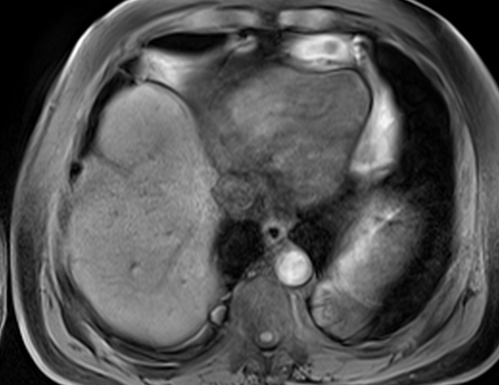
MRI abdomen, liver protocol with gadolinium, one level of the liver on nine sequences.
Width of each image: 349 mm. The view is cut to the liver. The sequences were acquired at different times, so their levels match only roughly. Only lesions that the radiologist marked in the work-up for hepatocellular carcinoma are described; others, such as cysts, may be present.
Image 1: Unenhanced T1 fat-sat.
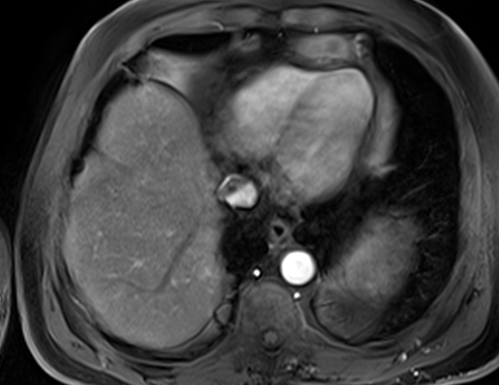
Image 2: Fat-suppressed T1, arterial phase.
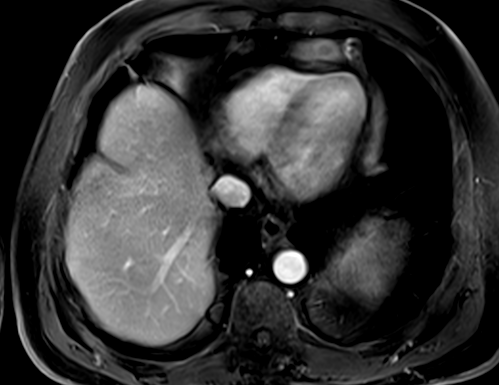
Image 3: T1 fat-sat after contrast, portal venous phase.
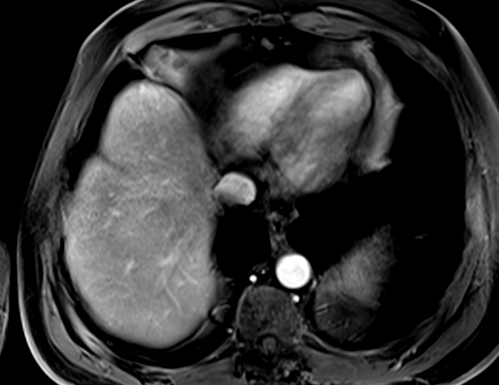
Image 4: Fat-suppressed T1, delayed phase.
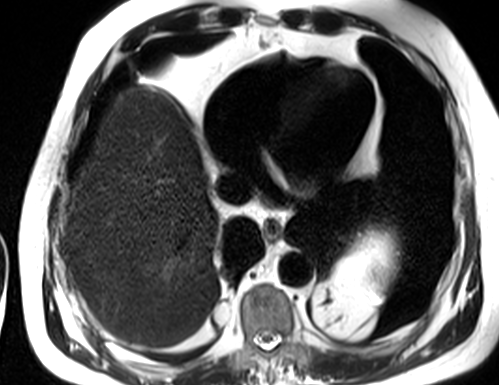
Image 5: Single-shot T2 without fat suppression.
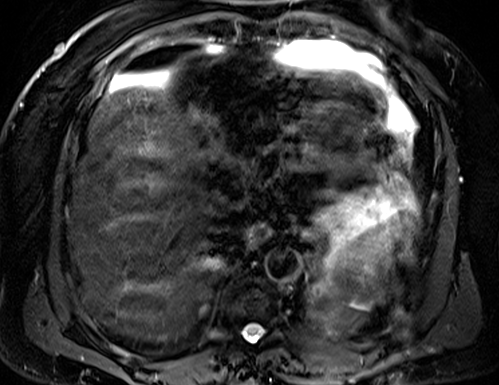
Image 6: T2 with fat suppression.
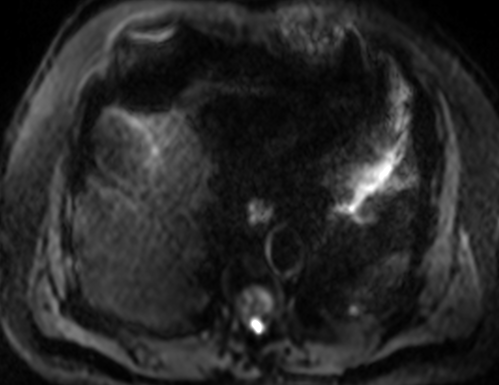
Image 7: Diffusion-weighted, low b-value (b = 50 s/mm²).
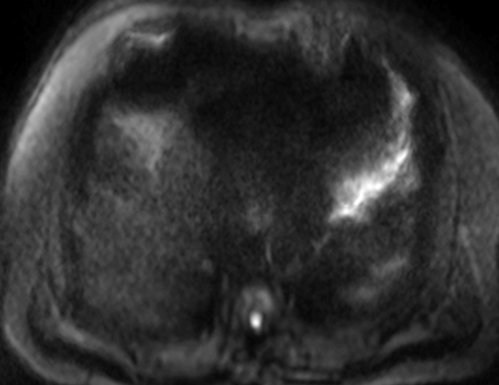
Image 8: DWI at high b-value (b = 600).
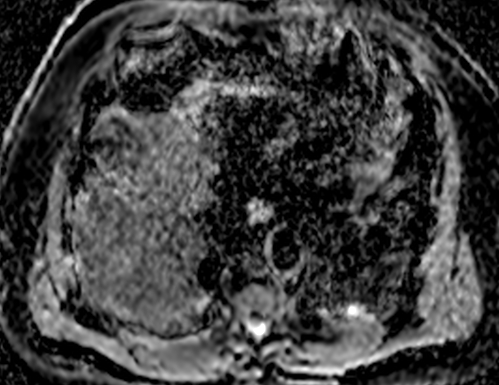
Image 9: ADC map.
{"impression": "This patient had no HCC. Known cirrhosis."}